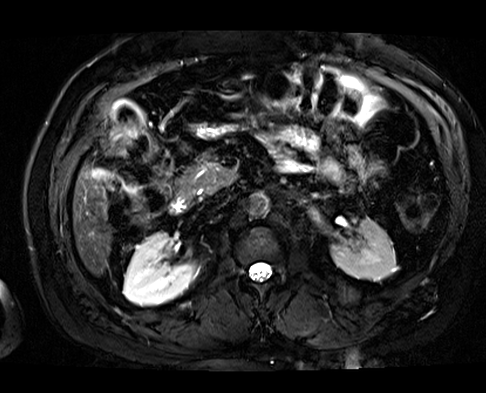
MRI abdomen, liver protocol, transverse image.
T2 with fat suppression.
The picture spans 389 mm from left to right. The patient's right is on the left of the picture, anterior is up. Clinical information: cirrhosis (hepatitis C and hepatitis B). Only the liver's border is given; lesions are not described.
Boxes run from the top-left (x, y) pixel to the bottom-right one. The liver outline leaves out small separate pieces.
The liver lies within (75, 164) to (109, 271).